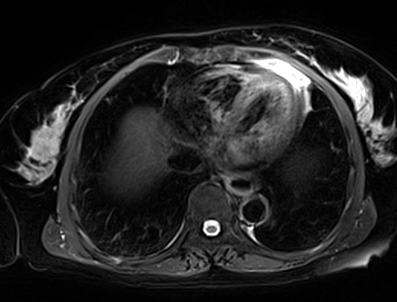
Liver MRI, axial slice.
T2 fat-sat.
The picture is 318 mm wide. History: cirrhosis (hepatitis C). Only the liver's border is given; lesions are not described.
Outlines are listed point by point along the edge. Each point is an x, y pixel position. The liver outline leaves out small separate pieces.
The outline of the liver runs through 134,110 150,110 152,112 158,112 163,116 169,129 172,153 166,158 164,162 166,171 160,176 140,187 133,188 131,190 119,190 111,184 108,178 108,163 120,139 120,133 126,119. Another part of it: 306,151 313,151 317,156 314,165 311,170 303,176 297,179 290,179 287,175 287,169 290,162 297,154 304,153.